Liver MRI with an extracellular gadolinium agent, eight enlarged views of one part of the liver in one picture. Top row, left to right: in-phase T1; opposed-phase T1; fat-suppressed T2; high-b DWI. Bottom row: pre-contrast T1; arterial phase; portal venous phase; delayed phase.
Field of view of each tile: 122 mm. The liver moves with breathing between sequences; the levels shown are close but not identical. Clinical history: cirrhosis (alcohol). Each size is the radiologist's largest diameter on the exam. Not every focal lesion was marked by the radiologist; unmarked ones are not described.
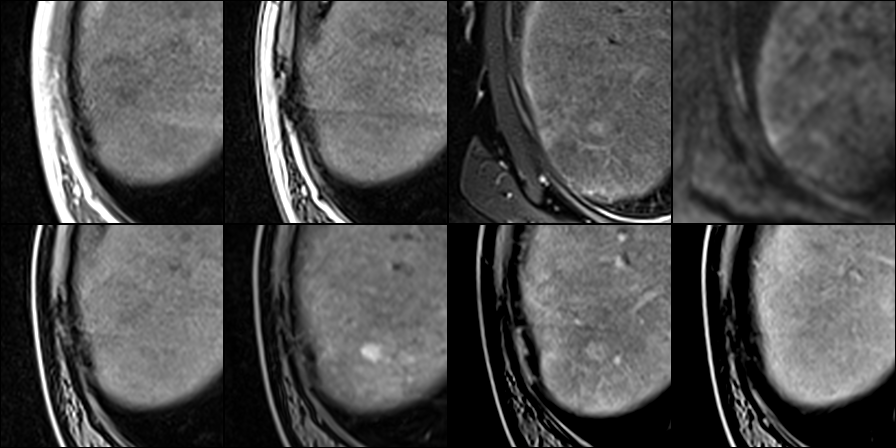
A nodule of 13 mm in segment 7 is seen. It has high signal on T2. It is darker than the liver on pre-contrast T1. It is hyperenhancing in the arterial phase. It stays brighter than the liver in the portal venous phase (no washout) and has no enhancing capsule. It cannot be told from the liver on high b-value diffusion or in the delayed phase.
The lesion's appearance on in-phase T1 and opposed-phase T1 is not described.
LR-2 (probably benign). Final label: hemangioma.